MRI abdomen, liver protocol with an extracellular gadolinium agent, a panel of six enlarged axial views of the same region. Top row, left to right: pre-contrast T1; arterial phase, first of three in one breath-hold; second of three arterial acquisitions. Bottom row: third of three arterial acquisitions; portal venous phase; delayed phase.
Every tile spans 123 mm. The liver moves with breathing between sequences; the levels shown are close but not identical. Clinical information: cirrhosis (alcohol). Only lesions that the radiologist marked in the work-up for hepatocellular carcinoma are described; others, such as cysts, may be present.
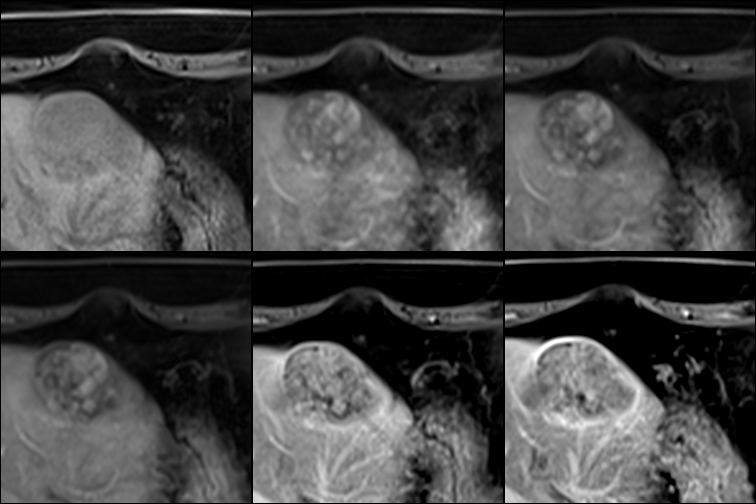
FINDINGS: This image shows a mass of 62 mm in segments 2 and 3. It has low signal on pre-contrast T1. It is darker than the liver in the arterial phase. It is darker than the liver in the arterial phase. It washes out in the portal venous phase. It washes out in the delayed phase. The radiologist also recorded an enhancing capsule. Arterial phase hyperenhancement was recorded for this lesion but is not obvious on these views.
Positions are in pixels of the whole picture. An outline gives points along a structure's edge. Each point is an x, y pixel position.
Outline of the mass on the third arterial phase tile: 52,343 90,346 139,384 144,390 144,400 129,412 106,416 96,422 74,419 57,412 39,396 31,383 34,357.
IMPRESSION: Mass of 62 mm in segments 2 and 3. Major LI-RADS features recorded: arterial phase hyperenhancement, washout and an enhancing capsule. Also recorded: mosaic architecture and necrosis. LR-5, definitely HCC. HCC by imaging criteria.